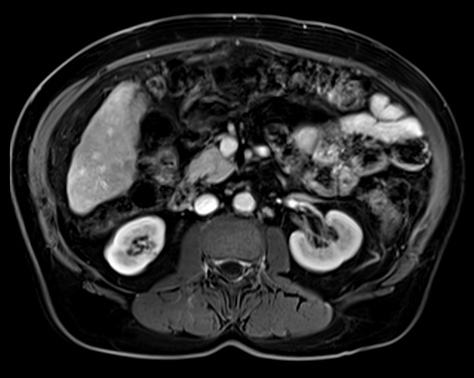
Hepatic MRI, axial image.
T1 fat-sat after contrast, portal venous phase.
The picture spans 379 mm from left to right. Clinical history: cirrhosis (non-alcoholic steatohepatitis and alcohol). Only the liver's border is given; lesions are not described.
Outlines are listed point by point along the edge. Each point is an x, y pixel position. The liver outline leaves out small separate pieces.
Liver outline: 129,86 131,87 134,97 141,101 135,122 135,128 132,134 132,162 129,177 122,187 113,193 107,196 99,196 85,209 79,210 74,206 71,195 72,171 74,169 75,158 78,150 83,144 90,126 98,115 120,89.